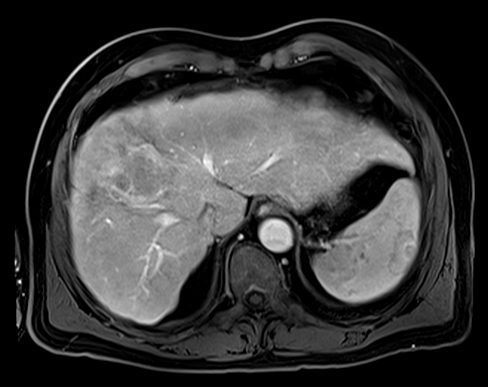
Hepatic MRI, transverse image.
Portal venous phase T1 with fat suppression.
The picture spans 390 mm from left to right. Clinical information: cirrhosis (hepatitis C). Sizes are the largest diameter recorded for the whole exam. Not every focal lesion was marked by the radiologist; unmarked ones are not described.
7.0 cm mass in segment 8. It is darker than the liver in the portal venous phase (washout) and has an enhancing capsule.
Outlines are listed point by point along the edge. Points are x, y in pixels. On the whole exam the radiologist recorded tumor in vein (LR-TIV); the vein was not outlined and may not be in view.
Outline of the mass: 144,145 152,147 175,167 175,180 159,196 147,201 132,199 122,195 108,178 108,171 119,158 120,150 123,147 142,147. Recorded as hepatocellular carcinoma.